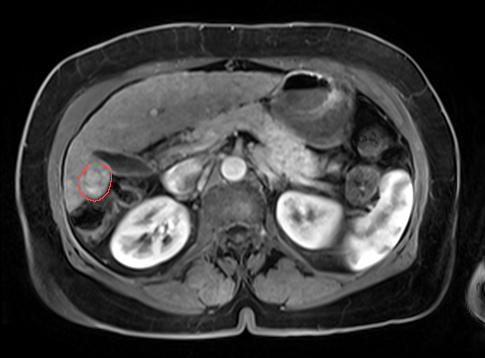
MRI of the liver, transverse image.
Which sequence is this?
T1 fat-sat after contrast, arterial phase.
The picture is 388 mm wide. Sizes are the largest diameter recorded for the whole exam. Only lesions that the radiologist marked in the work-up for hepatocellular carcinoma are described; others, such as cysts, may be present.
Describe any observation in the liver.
3.0 cm segment V mass. It shows arterial phase hyperenhancement.
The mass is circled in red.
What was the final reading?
Reading of the full exam: LR-5 (definitely HCC). Biopsy: well differentiated hepatocellular carcinoma.